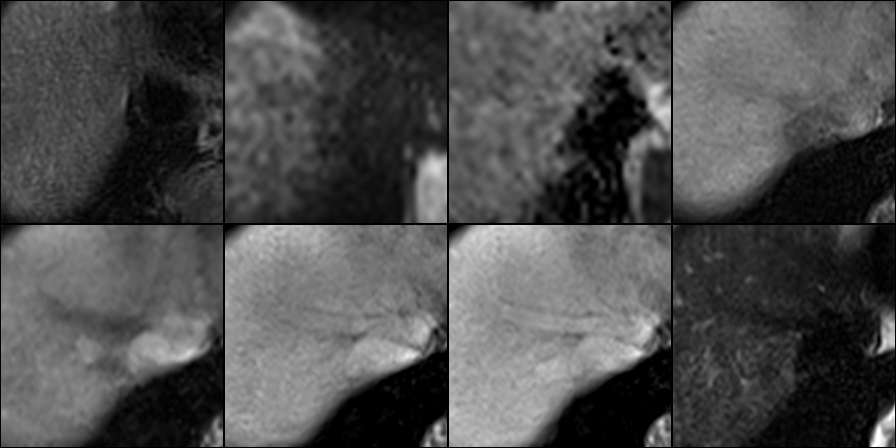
Hepatic MRI with an extracellular gadolinium agent, a panel of eight enlarged axial views of the same region.
Top row, left to right: fat-suppressed T2; high-b DWI; ADC map; pre-contrast T1. Bottom row: arterial phase; portal venous phase; delayed phase; T2 HASTE.
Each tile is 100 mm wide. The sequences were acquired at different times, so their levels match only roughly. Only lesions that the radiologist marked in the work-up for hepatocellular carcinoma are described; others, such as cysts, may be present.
FINDINGS: There is a lesion of 13 mm in segment 8. It is hyperenhancing in the arterial phase. It is not visible on T2, on the ADC map, on pre-contrast T1, in the portal venous phase or in the delayed phase. It is small, is seen only after contrast and enhances in the arterial phase without washout, which fits nodule-like arterial phase hyperenhancement (NAPH).
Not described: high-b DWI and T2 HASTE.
Impression: 13 mm lesion in segment 8. Major LI-RADS features recorded: arterial phase hyperenhancement. LR-3 (intermediate probability of malignancy). Recorded as a presumed dysplastic nodule; not diagnosed as HCC.